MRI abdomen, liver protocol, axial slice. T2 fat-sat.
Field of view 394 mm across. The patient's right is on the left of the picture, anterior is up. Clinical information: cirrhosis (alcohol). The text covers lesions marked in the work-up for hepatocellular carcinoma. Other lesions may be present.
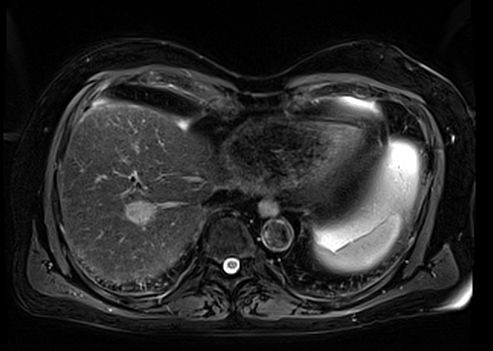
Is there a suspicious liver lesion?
This image shows a 30 mm mass in segment 7. It has high signal on T2.
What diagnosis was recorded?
Reading of the full exam: LR-5 (definitely HCC). Biopsy showed poorly differentiated hepatocellular carcinoma.